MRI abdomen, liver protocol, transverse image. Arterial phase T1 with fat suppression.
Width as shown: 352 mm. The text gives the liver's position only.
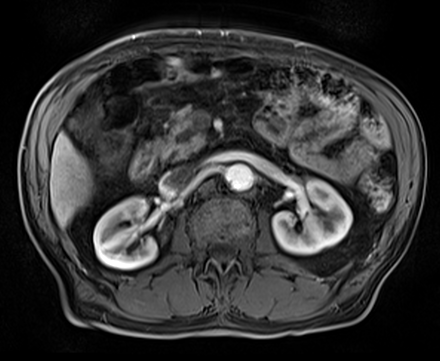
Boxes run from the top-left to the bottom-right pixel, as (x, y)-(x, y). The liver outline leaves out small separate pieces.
Bounding box of the liver: (53, 133)-(89, 224).